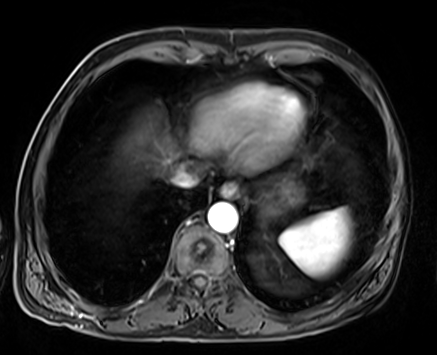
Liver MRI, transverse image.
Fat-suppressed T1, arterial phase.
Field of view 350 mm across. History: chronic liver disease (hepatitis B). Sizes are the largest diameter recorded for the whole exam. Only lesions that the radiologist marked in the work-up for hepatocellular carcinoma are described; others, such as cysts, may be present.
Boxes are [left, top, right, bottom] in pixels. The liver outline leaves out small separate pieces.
Bounding box of the liver: [117, 110, 170, 183].